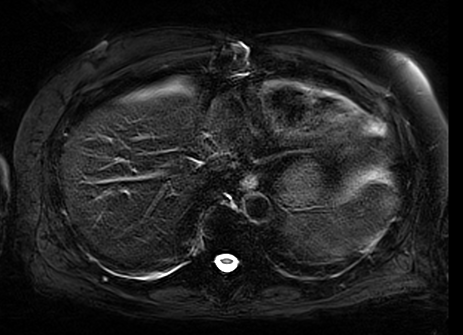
Hepatic MRI, T2 fat-sat, series of seven axial images through the liver, cranial to caudal.
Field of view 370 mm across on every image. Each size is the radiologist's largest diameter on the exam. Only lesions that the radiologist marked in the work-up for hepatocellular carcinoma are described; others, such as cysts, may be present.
1.
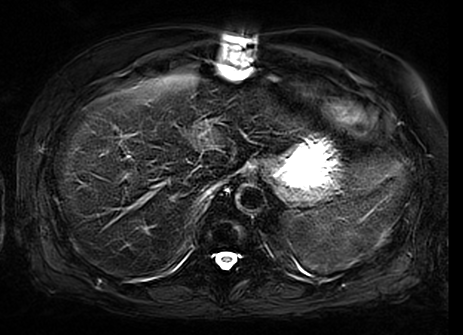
2. An observation in segments 2 and 4 is slightly brighter than the liver on T2.
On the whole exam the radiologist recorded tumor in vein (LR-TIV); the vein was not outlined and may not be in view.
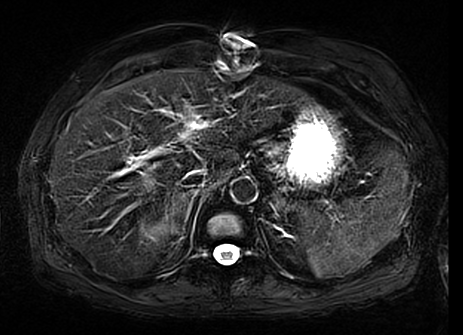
3. The observation is seen again.
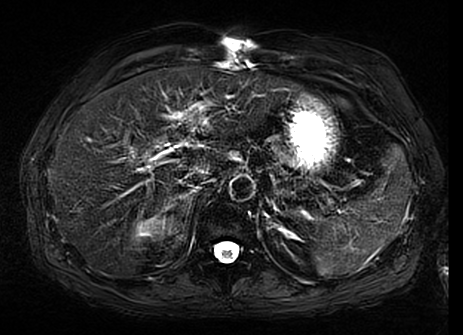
4. The observation is seen again.
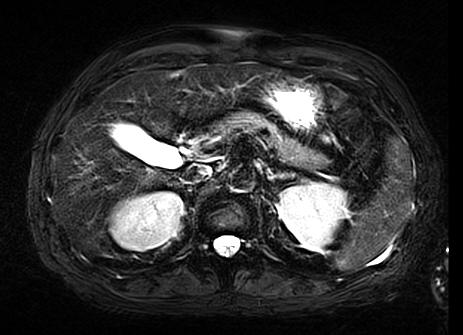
5.
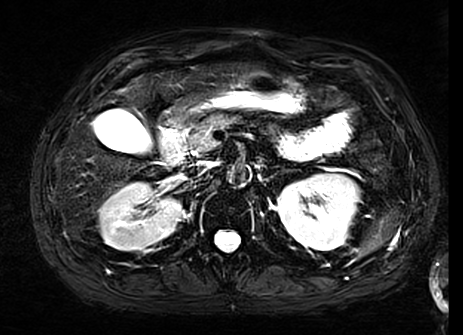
6.
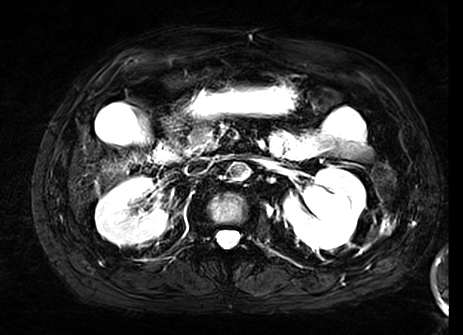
7.
Marked on the whole exam (one): observation in segments 2 and 4, biopsy-proven HCC. Recorded pattern: single tumor; Barcelona criteria: early stage. Background: cirrhosis. Background liver as recorded for the exam: mild cirrhotic distortion.